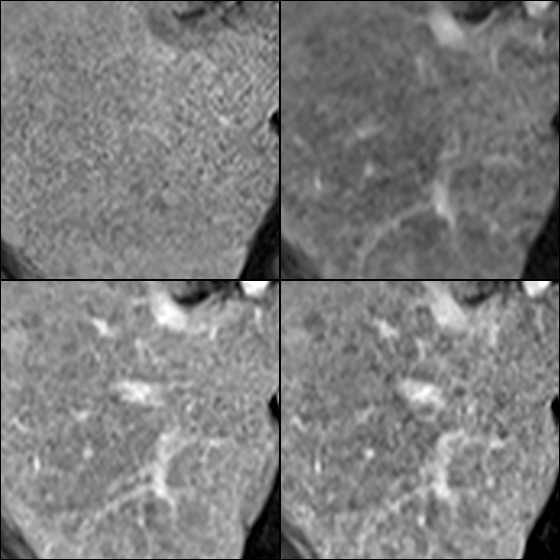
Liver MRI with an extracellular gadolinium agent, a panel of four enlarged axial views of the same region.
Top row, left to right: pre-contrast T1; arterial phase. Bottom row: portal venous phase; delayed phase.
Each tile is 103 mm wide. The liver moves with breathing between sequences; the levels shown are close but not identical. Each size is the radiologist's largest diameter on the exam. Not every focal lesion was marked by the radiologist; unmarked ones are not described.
This patient had no HCC. Background: cirrhosis.